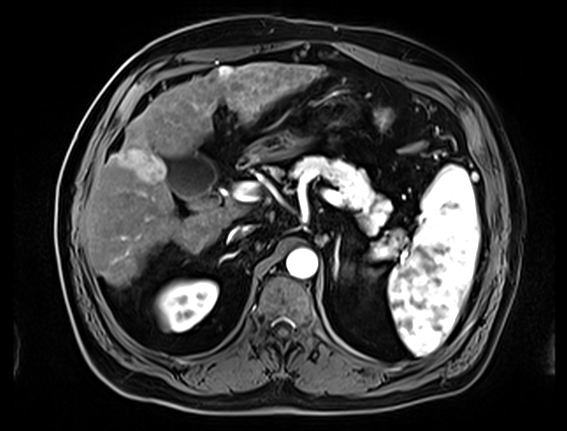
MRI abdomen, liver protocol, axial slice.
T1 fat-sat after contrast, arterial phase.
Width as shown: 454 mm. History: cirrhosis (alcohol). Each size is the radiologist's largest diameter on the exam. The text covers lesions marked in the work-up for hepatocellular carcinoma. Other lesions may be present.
Reading: There is an observation of 48 mm in segment 5. It shows arterial phase hyperenhancement.
Summary: On the whole exam it was read as LR-5 (definitely HCC). Tissue diagnosis: well differentiated HCC.